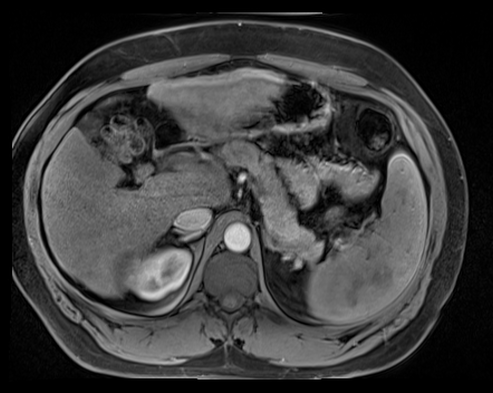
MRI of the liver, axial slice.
Fat-suppressed T1, arterial phase.
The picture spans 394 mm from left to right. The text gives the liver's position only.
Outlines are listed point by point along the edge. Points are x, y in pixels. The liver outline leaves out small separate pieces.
The outline of the liver runs through 77,126 113,160 117,170 117,180 126,189 135,189 146,183 148,179 165,172 172,172 173,170 216,169 222,172 224,193 224,199 222,202 191,204 178,209 173,213 164,222 156,236 143,248 134,250 128,257 125,269 118,278 118,291 116,294 112,295 92,293 82,284 69,276 59,264 56,252 50,240 46,210 46,182 44,179 44,170 48,156. Another part of it: 229,68 258,68 267,70 270,73 273,73 280,81 279,93 272,101 266,107 261,108 247,120 236,126 196,126 188,124 178,120 163,106 157,104 152,98 153,85 157,80 196,76 209,73 212,70.